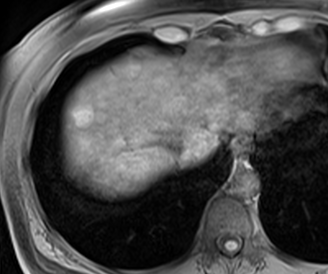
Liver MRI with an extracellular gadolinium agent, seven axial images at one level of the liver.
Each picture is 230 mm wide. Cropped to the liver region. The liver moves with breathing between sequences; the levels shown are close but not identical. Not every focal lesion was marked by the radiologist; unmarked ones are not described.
1. Fat-suppressed T1 before contrast. A lesion of 16 mm in segment 8 has high signal on pre-contrast T1.
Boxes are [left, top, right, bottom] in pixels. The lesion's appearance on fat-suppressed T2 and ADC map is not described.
The lesion lies within [76, 110, 93, 127].
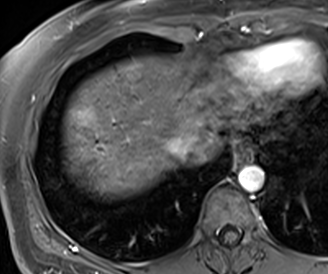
2. Fat-suppressed T1, arterial phase. The lesion is hyperintense in the arterial phase. Position of the lesion: [77, 110, 96, 127].
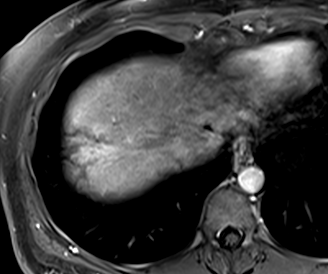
3. T1 fat-sat after contrast, portal venous phase. The lesion is not visible in the portal venous phase.
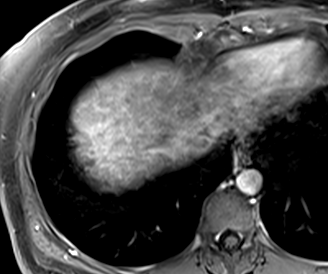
4. Fat-suppressed T1, delayed phase. The lesion is about isointense to the liver in the delayed phase and has no enhancing capsule. Position of the lesion: [77, 107, 97, 126].
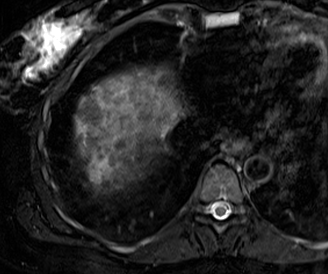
5. T2 fat-sat.
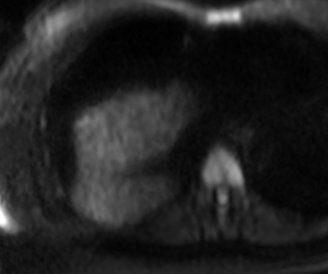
6. Diffusion-weighted, high b-value (b = 600). The lesion is not visible on high b-value diffusion.
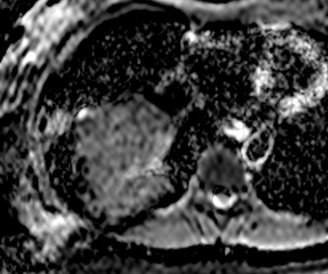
7. Apparent diffusion coefficient map.
The radiologist also recorded washout in the delayed phase, which is at most subtle on these images. Major features: arterial phase hyperenhancement and washout. LI-RADS category LR-5 (definitely HCC). HCC by imaging criteria.